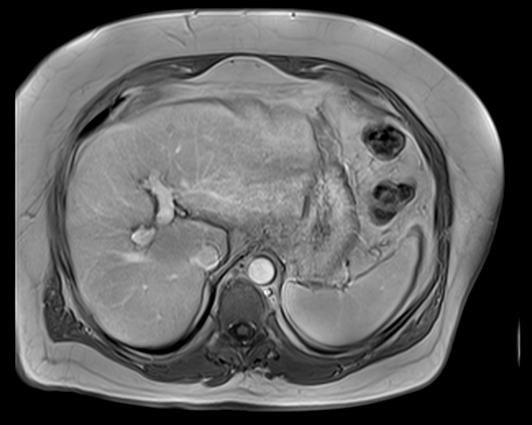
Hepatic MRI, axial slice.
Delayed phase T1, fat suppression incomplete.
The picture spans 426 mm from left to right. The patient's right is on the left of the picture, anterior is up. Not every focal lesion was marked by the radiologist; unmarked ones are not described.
{"impression": "This patient had no HCC. Background: cirrhosis."}